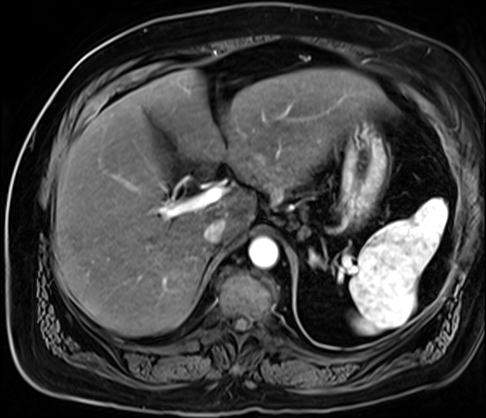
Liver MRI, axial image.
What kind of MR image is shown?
T1 fat-sat after contrast, arterial phase.
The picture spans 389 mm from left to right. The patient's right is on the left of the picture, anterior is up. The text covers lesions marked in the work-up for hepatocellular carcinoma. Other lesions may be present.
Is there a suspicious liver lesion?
No hepatocellular carcinoma was diagnosed in this patient. Chronic liver disease without cirrhosis.
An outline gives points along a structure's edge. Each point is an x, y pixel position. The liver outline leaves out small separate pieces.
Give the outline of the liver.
The outline of the liver runs through 191,71 201,75 208,114 225,150 229,145 231,107 237,92 283,73 341,71 358,75 377,85 386,99 405,114 395,116 378,108 356,123 345,141 334,146 326,160 316,165 306,178 287,186 268,180 259,188 241,179 225,158 190,160 185,157 176,133 143,105 155,153 172,176 156,207 159,217 172,222 205,210 241,189 254,193 255,205 246,226 225,241 222,237 228,224 224,219 217,219 204,229 202,235 211,248 189,303 178,317 147,330 118,327 92,313 80,301 57,264 59,180 70,150 90,123 121,99 144,87.